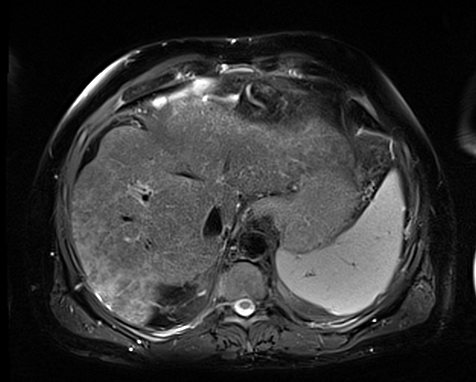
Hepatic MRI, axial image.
T2 with fat suppression.
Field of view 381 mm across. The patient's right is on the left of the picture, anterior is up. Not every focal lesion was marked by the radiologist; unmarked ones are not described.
1.5 cm lesion in segment 8. It is about isointense to the liver on T2. It is cut away from its widest part here.